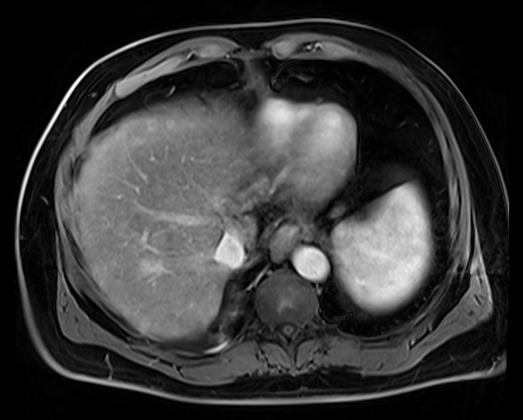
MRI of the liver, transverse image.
Arterial phase T1 with fat suppression.
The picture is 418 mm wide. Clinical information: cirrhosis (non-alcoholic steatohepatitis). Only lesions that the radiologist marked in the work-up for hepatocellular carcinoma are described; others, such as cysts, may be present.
This image shows a 26 mm segment VIII lesion. It has nearly the same signal as the liver in the arterial phase. It is cut away from its widest part here. The radiologist also recorded arterial phase hyperenhancement, which is hard to see on this image.
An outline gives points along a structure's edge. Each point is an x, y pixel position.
Outline of the lesion: 157,231 162,231 165,233 165,243 167,247 165,249 155,247 151,244 151,239. With all sequences, the radiologist's category is LR-3, intermediate probability of malignancy. Recorded as a presumed dysplastic nodule; not diagnosed as HCC.